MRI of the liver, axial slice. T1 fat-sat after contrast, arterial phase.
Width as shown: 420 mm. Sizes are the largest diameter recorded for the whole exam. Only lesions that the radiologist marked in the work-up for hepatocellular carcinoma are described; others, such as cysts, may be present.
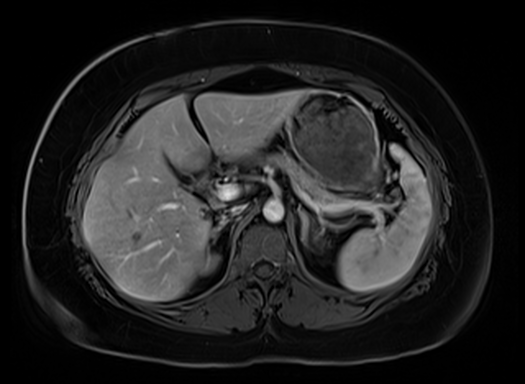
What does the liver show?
A 14 mm segment 5 nodule is seen. It is darker than the liver in the arterial phase.